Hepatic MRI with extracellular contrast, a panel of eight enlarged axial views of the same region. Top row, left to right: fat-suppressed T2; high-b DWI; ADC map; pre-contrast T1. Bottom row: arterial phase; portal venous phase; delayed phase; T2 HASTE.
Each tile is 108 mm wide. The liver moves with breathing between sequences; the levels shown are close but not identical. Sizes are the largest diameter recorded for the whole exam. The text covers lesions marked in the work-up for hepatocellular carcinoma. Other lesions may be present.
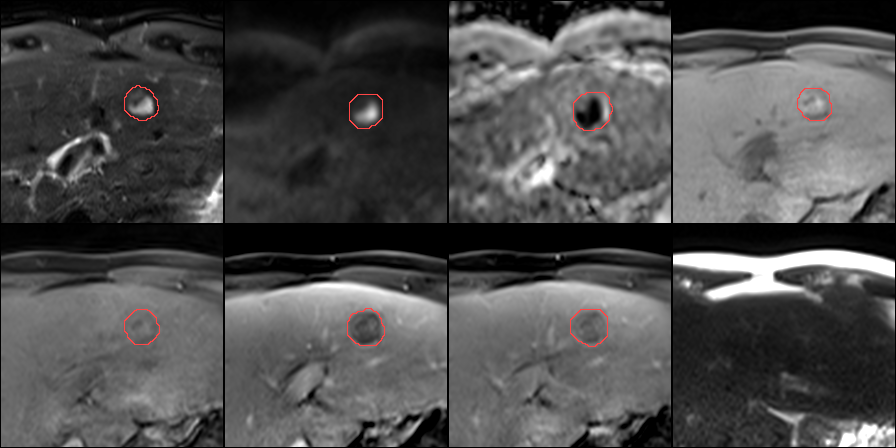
{"findings": "An 18 mm segment 2 observation is seen. It is brighter than the liver on T2. It is much brighter than the liver on high b-value diffusion. It can be seen on the ADC map. It is mildly hyperintense on pre-contrast T1. It has nearly the same signal as the liver in the arterial phase. It shows washout in the portal venous phase. It is darker than the liver in the delayed phase (washout). An enhancing capsule was recorded for this lesion. Arterial phase hyperenhancement was recorded for this lesion but is not obvious on these views.",
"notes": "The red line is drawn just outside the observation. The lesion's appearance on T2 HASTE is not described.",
"impression": "Observation of 18 mm in segment 2. Further features on the exam: blood products in the lesion and necrosis. LR-5, definitely HCC. HCC by imaging criteria."}